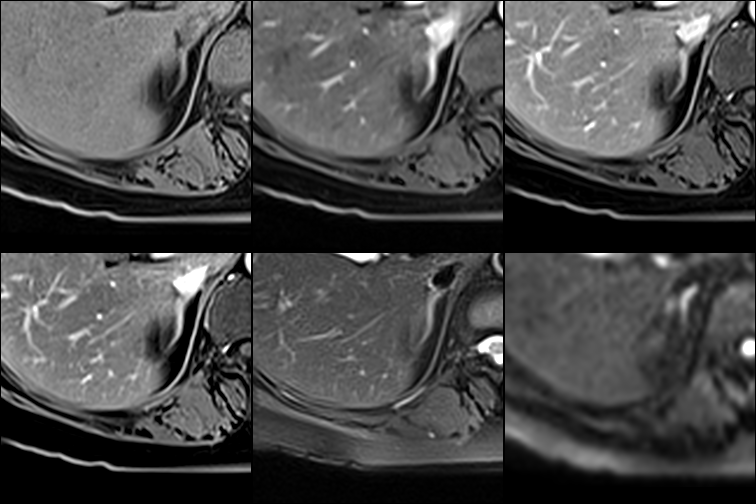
MRI of the liver with extracellular contrast, six enlarged views of one part of the liver in one picture.
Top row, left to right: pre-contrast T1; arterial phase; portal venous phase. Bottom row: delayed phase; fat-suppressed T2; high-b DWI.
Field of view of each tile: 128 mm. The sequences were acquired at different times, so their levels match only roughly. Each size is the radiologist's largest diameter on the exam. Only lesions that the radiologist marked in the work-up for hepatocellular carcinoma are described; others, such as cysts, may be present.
Conclusion: No hepatocellular carcinoma was diagnosed in this patient. Chronic liver disease without cirrhosis.